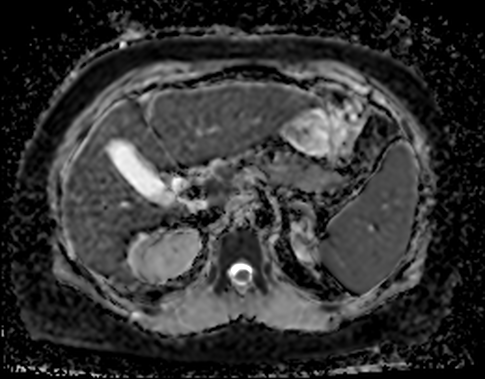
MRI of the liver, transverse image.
ADC map.
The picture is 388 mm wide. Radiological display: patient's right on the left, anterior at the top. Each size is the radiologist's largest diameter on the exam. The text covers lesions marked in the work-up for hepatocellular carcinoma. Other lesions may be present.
Summary: No hepatocellular carcinoma was diagnosed in this patient. Known cirrhosis.